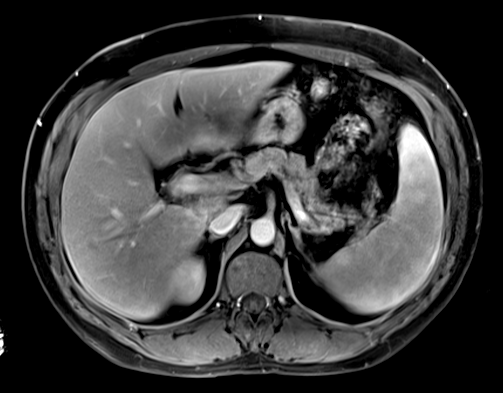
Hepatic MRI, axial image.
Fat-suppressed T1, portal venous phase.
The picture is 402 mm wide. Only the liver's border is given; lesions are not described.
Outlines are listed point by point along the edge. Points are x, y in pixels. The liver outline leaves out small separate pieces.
The liver's border passes through 261,64 288,65 251,98 246,109 236,105 211,110 192,109 179,85 172,88 170,115 159,129 165,144 180,144 211,131 230,140 228,145 192,147 187,144 178,153 161,161 137,137 150,191 158,201 174,207 191,206 215,198 223,198 225,203 205,221 190,252 176,266 170,297 160,309 145,319 135,319 106,307 82,284 71,250 64,238 63,187 84,132 113,99 151,79 174,71 245,68.